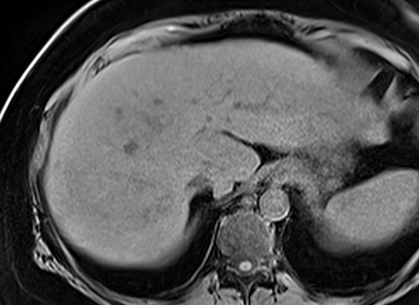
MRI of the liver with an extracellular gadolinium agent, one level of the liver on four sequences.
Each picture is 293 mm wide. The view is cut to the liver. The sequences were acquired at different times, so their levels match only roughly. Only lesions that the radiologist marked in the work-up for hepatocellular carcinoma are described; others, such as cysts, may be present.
Image 1: Fat-suppressed T1 before contrast.
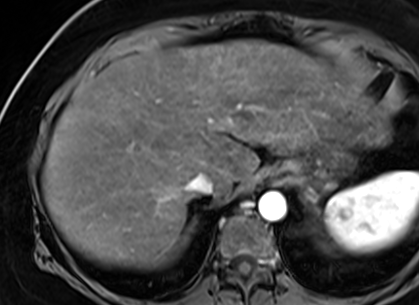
Image 2: Arterial phase T1 with fat suppression.
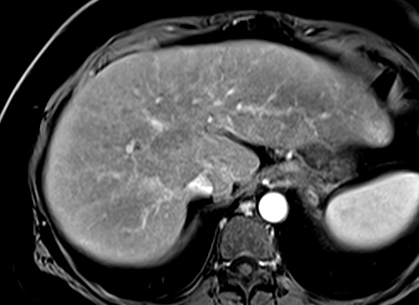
Image 3: T1 fat-sat after contrast, portal venous phase.
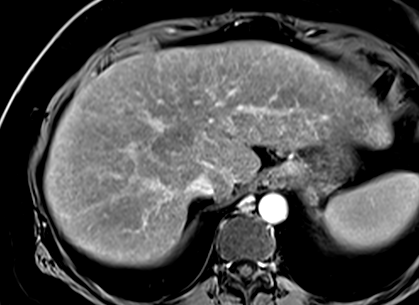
Image 4: Fat-suppressed T1, delayed phase.
{"impression": "No hepatocellular carcinoma was diagnosed in this patient. The liver is cirrhotic."}